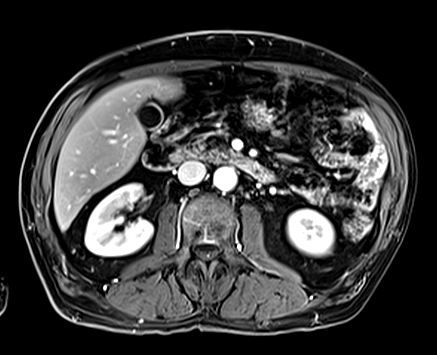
MRI of the liver, axial slice.
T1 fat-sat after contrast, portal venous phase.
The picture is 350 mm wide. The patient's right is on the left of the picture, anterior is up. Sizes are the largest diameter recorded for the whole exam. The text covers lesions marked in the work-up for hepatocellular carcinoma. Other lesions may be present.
Impression: No HCC was found on this exam. No cirrhosis was recorded.
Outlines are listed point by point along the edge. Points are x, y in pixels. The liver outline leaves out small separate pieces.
The outline of the liver runs through (148, 80) (171, 81) (178, 88) (175, 98) (172, 101) (167, 102) (163, 99) (150, 95) (137, 103) (134, 113) (144, 132) (144, 142) (141, 150) (135, 159) (116, 179) (107, 182) (95, 190) (85, 200) (67, 227) (62, 227) (57, 217) (54, 191) (56, 188) (59, 157) (66, 141) (89, 109) (104, 97) (124, 84).